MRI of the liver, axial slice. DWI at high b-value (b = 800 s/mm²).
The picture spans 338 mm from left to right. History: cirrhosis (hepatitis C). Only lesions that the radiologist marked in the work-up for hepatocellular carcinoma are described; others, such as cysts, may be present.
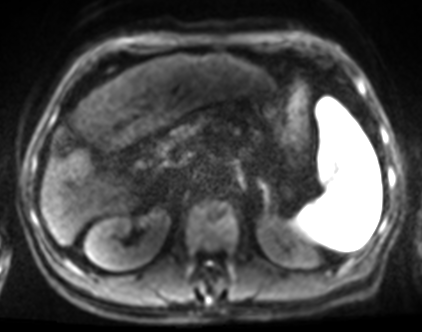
2.9 cm segment 5 observation. It is brighter than the liver on high b-value diffusion.
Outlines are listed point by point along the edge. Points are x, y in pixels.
Outline of the observation: 80,149 86,151 89,156 89,171 82,176 71,176 67,171 69,157. With all sequences, the radiologist's category is LR-5 (definitely HCC). Biopsy: well differentiated hepatocellular carcinoma.